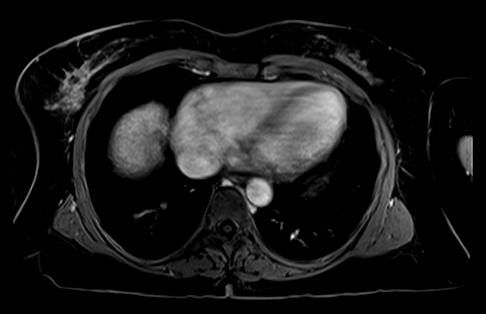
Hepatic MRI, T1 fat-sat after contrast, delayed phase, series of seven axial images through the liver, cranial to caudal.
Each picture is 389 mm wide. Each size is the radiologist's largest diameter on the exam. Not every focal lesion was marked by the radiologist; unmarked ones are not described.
(1/7)
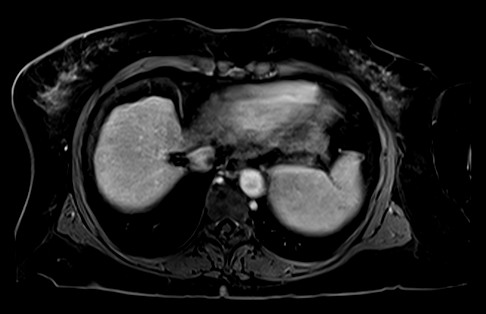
(2/7)
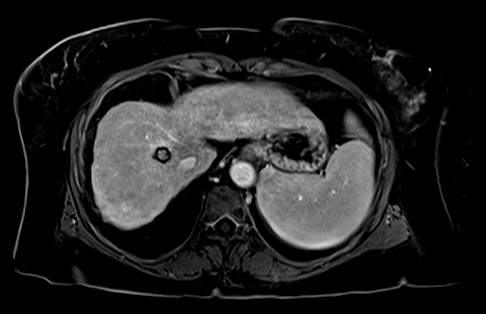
(3/7) A lesion of 1.1 cm in segment VIII shows no washout in the delayed phase and has no enhancing capsule.
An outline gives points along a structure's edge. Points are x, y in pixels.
Outline of the lesion in segment VIII: 124,202 129,202 132,205 131,209 124,209.
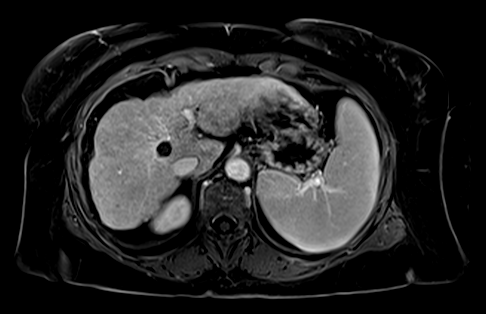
(4/7)
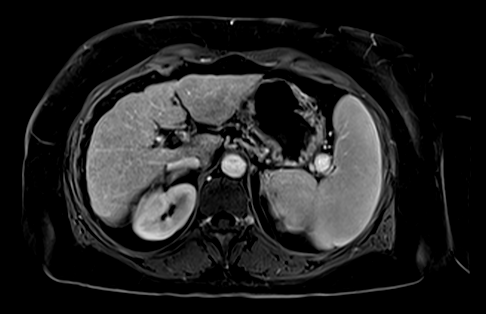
(5/7)
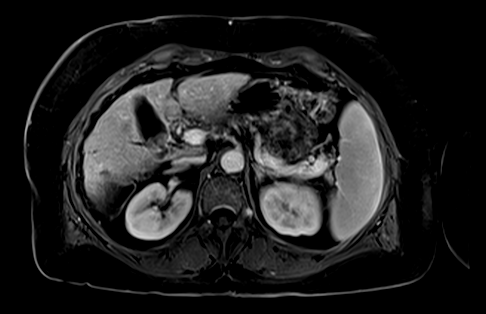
(6/7)
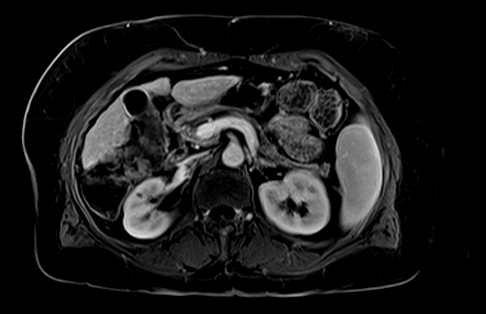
(7/7)
The 1.3 cm segment V lesion has no correlate in the delayed phase. Marked on the whole exam (two): lesion of 1.1 cm in segment VIII, LR-3, presumed dysplastic nodule; lesion of 1.3 cm in segment V, LR-4, biopsy-proven HCC. Single tumor, very early stage by the Barcelona criteria. Background: cirrhosis. Background liver as recorded for the exam: extensive cirrhotic distortion and a nodular contour.